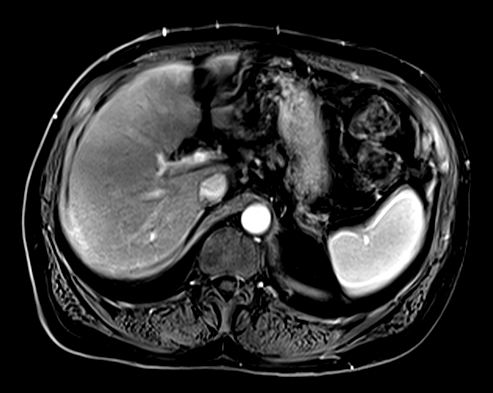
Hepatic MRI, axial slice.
Fat-suppressed T1, portal venous phase.
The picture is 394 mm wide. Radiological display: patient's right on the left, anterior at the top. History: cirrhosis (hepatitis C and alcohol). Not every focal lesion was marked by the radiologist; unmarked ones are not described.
Findings: This image shows a lesion of 9 mm in segment VIII. It is about isointense to the liver in the portal venous phase and shows no capsule. Washout in the portal venous phase was recorded for this lesion and is subtle at most on this image.
Conclusion: On the whole exam it was read as LR-4, probably HCC. Recorded as a presumed dysplastic nodule; not diagnosed as HCC.